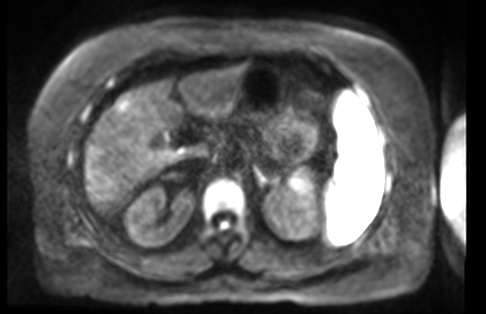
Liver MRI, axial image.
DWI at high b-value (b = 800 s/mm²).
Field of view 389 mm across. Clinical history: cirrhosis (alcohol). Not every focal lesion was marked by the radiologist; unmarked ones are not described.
- Findings: A 13 mm segment 5 nodule is seen. It has high signal on high b-value diffusion.